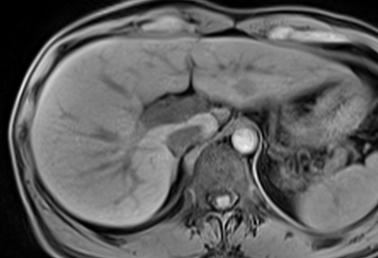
Liver MRI with extracellular contrast, six axial images at one level of the liver.
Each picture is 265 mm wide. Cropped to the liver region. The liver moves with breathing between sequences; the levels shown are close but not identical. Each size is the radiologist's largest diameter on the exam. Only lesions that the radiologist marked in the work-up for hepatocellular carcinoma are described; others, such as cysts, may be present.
Image 1: Unenhanced T1 fat-sat. An 18 mm segment 3 lesion is darker than the liver on pre-contrast T1.
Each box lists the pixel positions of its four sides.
The lesion lies within left=237, top=81, right=254, bottom=95.
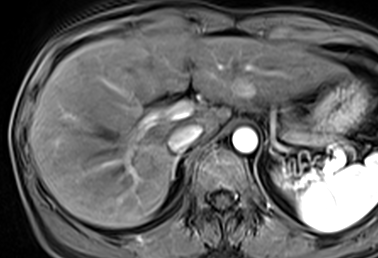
Image 2: Arterial phase T1 with fat suppression. The lesion is hyperenhancing in the arterial phase. Position of the lesion: left=233, top=79, right=254, bottom=97.
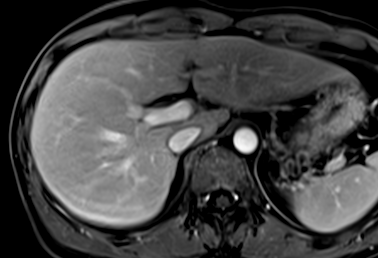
Image 3: Portal venous phase T1 with fat suppression. The lesion is darker than the liver in the portal venous phase (washout). Bounding box of the lesion: left=233, top=79, right=251, bottom=98.
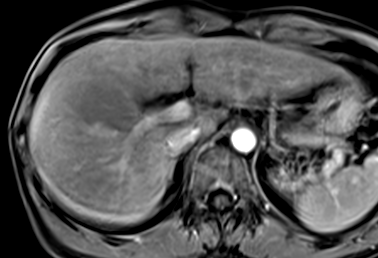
Image 4: Delayed phase T1 with fat suppression. The lesion washes out in the delayed phase. Bounding box of the lesion: left=228, top=77, right=249, bottom=98.
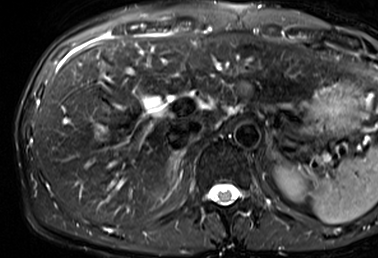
Image 5: T2 fat-sat. The lesion is slightly brighter than the liver on T2. The lesion lies within left=238, top=82, right=253, bottom=98.
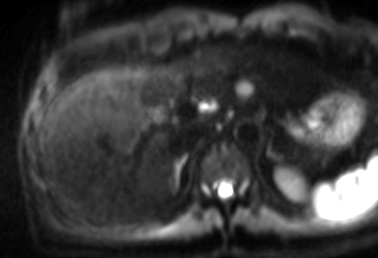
Image 6: DWI at high b-value, b600. The lesion is much brighter than the liver on high b-value diffusion. Bounding box of the lesion: left=236, top=82, right=252, bottom=95.
An enhancing capsule was recorded for this lesion. Major LI-RADS features recorded: arterial phase hyperenhancement, washout and an enhancing capsule. LR-5, definitely HCC. Biopsy: moderately differentiated hepatocellular carcinoma.